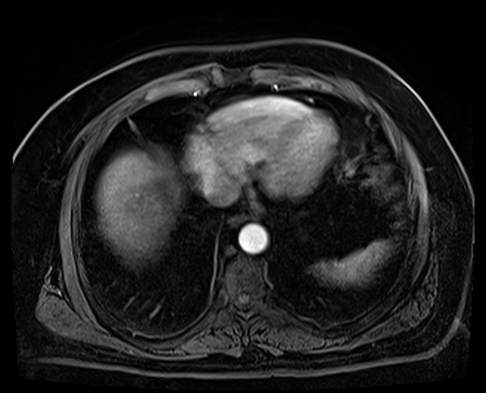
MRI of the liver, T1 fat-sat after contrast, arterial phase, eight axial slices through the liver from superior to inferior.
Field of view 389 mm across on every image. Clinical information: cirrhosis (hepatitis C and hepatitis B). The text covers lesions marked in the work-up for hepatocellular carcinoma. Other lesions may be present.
(1/8)
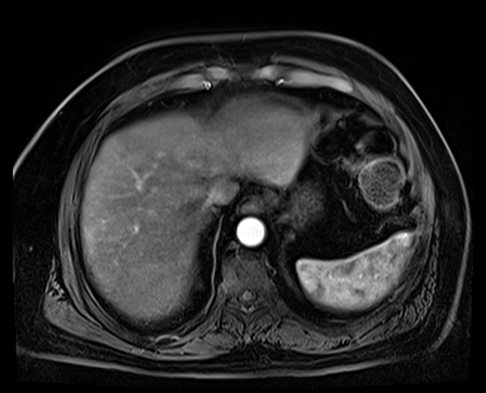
(2/8)
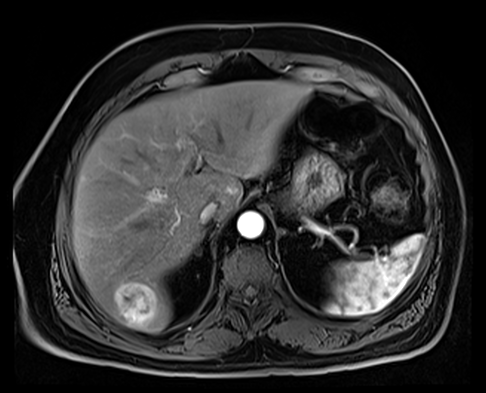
(3/8) A lesion of 5.0 cm in segments 6 and 7 is hyperenhancing in the arterial phase. A lesion of 1.4 cm in segment 1 shows arterial phase hyperenhancement.
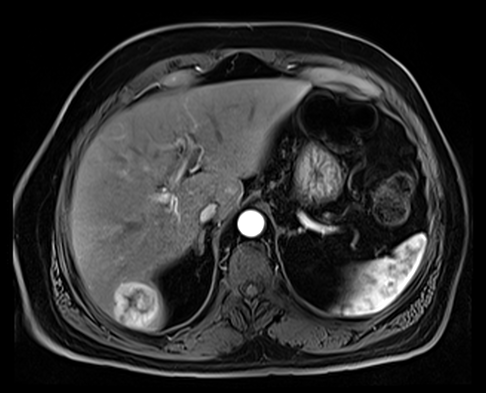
(4/8) The lesion in segments 6 and 7 is seen again. The lesion in segment 1 is seen again.
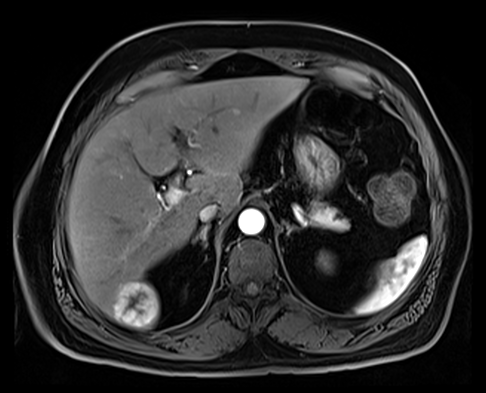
(5/8) The lesion in segments 6 and 7 is seen again.
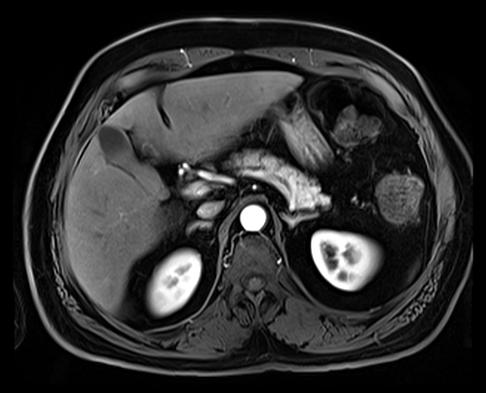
(6/8)
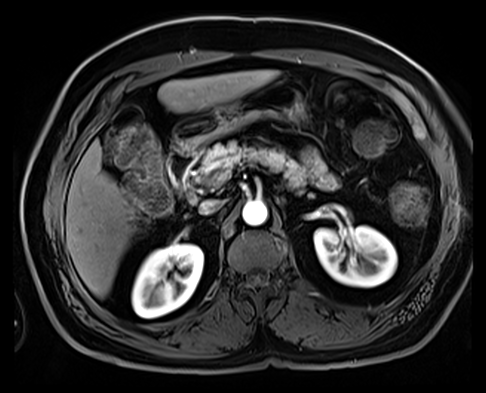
(7/8)
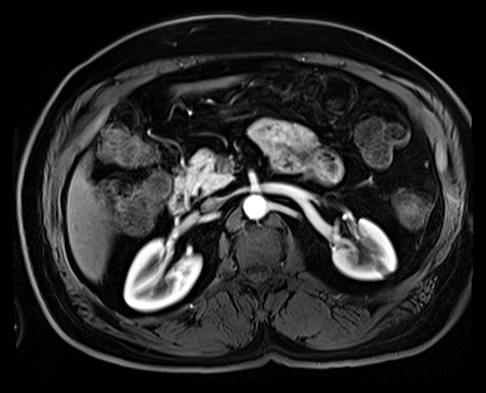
(8/8)
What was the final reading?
Marked on the whole exam (two): 5.0 cm lesion in segments 6 and 7, LR-5, HCC by imaging; 1.4 cm lesion in segment 1, LR-5, HCC by imaging. Recorded pattern: single tumor with satellite nodules; Barcelona criteria: beyond early stage. Background liver as recorded for the exam: mild cirrhotic distortion.